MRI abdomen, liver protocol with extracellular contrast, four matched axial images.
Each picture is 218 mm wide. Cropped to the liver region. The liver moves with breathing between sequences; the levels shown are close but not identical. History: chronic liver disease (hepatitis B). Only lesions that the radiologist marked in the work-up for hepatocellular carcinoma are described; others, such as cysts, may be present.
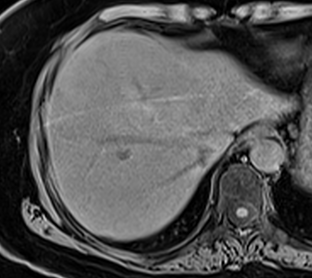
1. Fat-suppressed T1 before contrast.
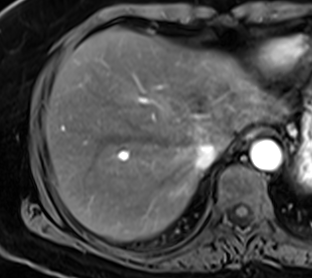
2. Fat-suppressed T1, arterial phase.
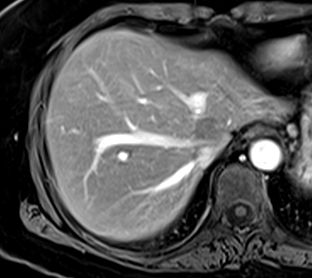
3. Fat-suppressed T1, portal venous phase.
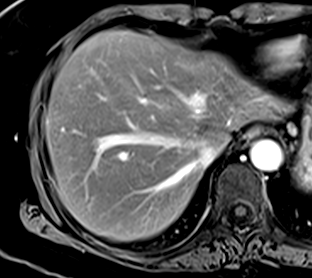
4. Fat-suppressed T1, delayed phase.
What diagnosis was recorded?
No hepatocellular carcinoma was diagnosed in this patient.